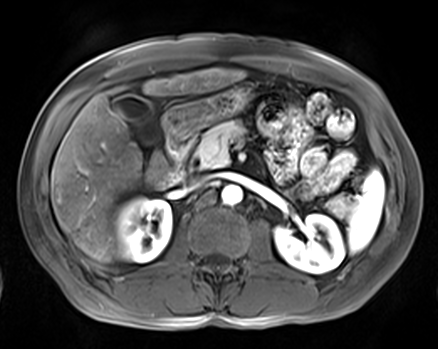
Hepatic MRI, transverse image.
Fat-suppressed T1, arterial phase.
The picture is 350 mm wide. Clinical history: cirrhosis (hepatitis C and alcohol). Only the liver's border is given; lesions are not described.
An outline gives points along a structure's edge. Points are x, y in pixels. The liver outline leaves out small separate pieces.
Liver outline: 104,92 108,93 106,102 110,106 111,111 125,126 125,130 128,131 125,138 125,147 128,149 131,156 128,183 120,198 113,205 113,219 111,221 110,228 111,242 119,257 113,257 110,259 102,259 96,256 77,242 60,220 55,208 54,196 52,193 52,178 54,175 55,163 59,156 60,147 67,136 67,133 79,114. A separate part of the liver in this plane: 210,69 242,70 244,74 239,79 230,81 220,88 202,91 200,93 156,95 148,91 148,86 156,80 172,80 182,75 200,74.